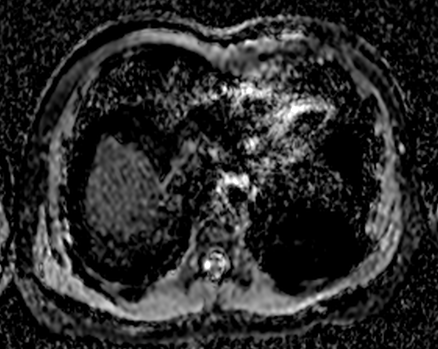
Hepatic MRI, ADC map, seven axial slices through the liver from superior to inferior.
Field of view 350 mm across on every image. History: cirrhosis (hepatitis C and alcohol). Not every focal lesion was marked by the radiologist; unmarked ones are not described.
1.
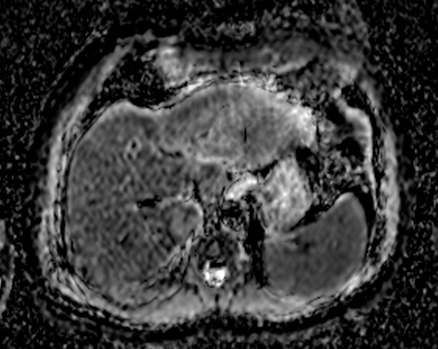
2. A mass of 3.2 cm in segment VII has a higher ADC than the liver.
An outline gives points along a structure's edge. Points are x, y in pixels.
The outline of the mass runs through (183, 203) (191, 203) (197, 209) (197, 222) (195, 224) (194, 230) (189, 235) (185, 237) (178, 237) (171, 233) (170, 222) (171, 218).
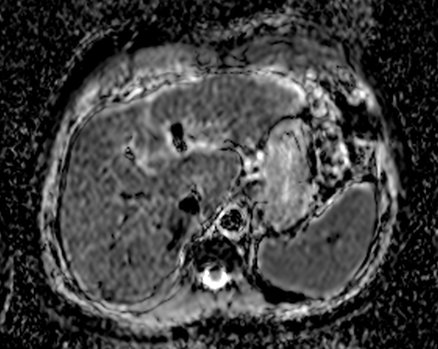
3. The mass is seen again. Outline of the mass: (181, 197) (192, 197) (198, 205) (198, 224) (186, 238) (178, 237) (170, 230) (171, 212).
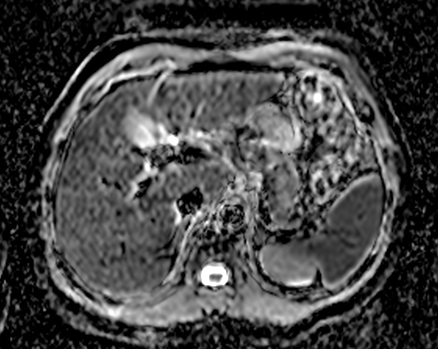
4.
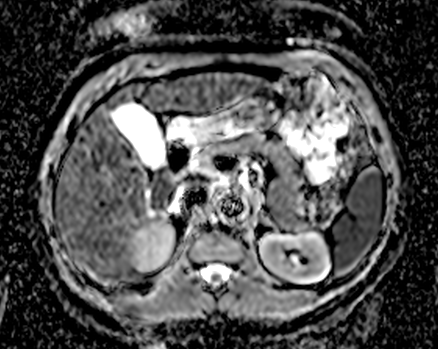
5.
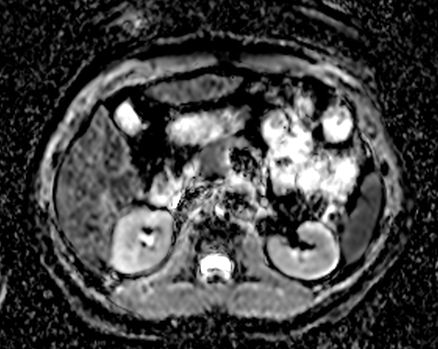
6.
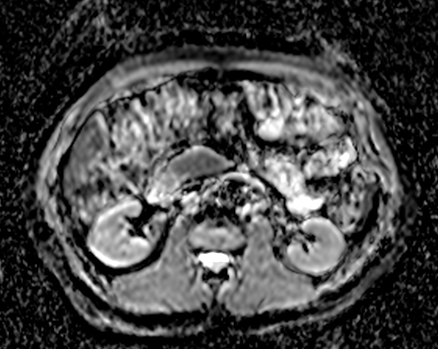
7.
One lesion marked on this exam: mass of 3.2 cm in segment VII, LR-5, biopsy-proven HCC. Single tumor, early stage by the Barcelona criteria. The radiologist recorded moderate cirrhotic distortion.